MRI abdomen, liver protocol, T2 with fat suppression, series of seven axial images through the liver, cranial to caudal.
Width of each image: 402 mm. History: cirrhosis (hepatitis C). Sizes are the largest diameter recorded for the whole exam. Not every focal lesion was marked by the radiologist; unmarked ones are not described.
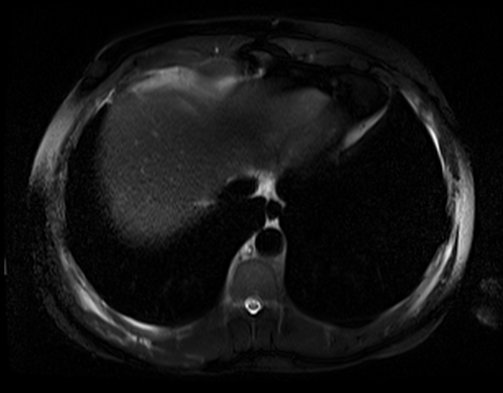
(1/7)
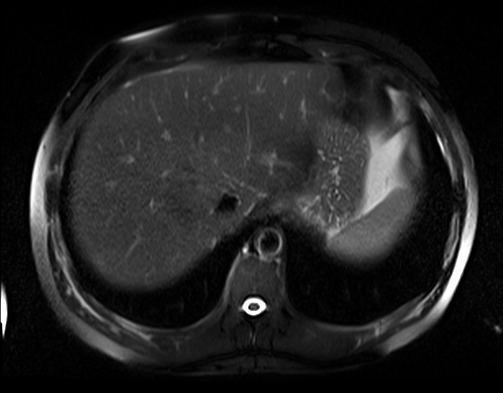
(2/7)
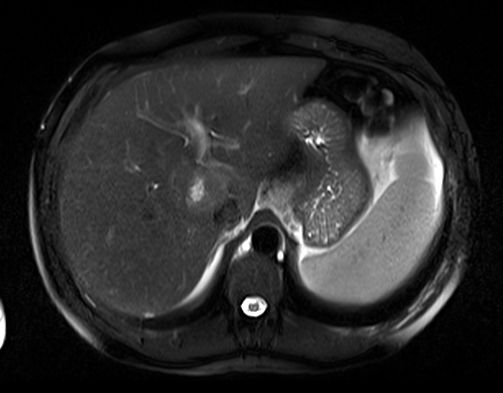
(3/7)
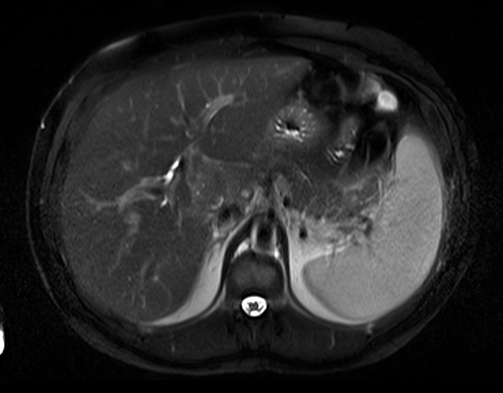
(4/7) A lesion of 70 mm in segment 1 is slightly brighter than the liver on T2.
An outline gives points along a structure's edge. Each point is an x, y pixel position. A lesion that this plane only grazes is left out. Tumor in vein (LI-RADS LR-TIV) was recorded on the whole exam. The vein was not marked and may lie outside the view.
Outline of the lesion in segment 1: 200,162 213,163 228,170 251,188 253,196 246,205 230,204 203,225 192,225 175,215 175,208 168,200 168,189 178,170.
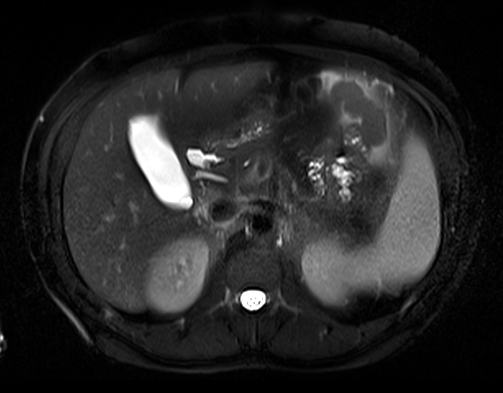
(5/7)
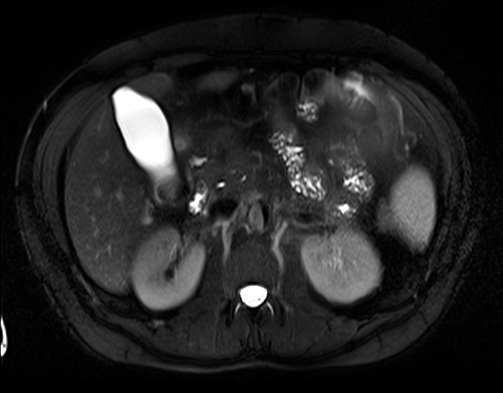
(6/7)
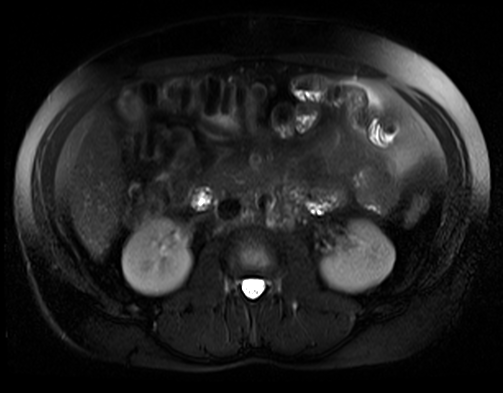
(7/7)
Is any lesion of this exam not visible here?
The 19 mm lesion in segment 7 has no correlate on T2. The 22 mm segment 8 lesion is not visible on T2. The lesion of 24 mm in segment 5 cannot be told from the liver on T2.
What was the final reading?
Marked on the whole exam (four): 19 mm segment 7 lesion, LR-5, biopsy-proven HCC; lesion of 70 mm in segment 1, recorded as HCC; lesion of 24 mm in segment 5, LR-3, presumed dysplastic nodule; 22 mm segment 8 lesion, LR-3, biopsy-proven dysplastic nodule. Recorded pattern: multiple tumors; Barcelona criteria: beyond early stage. The radiologist recorded mild cirrhotic distortion.